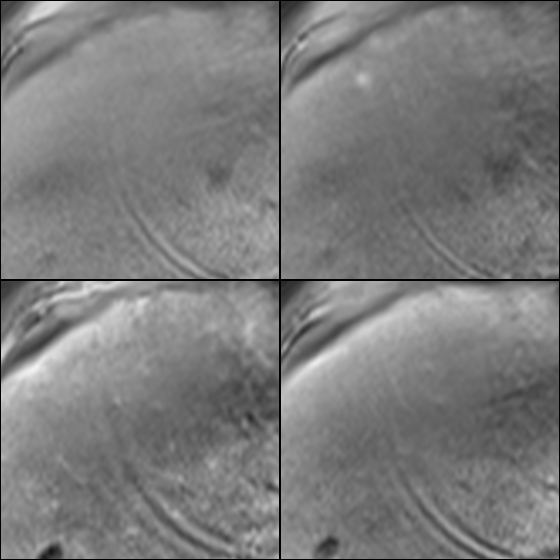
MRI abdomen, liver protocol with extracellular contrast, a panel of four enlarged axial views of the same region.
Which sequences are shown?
Tiles from left to right. Upper row: pre-contrast T1; arterial phase. Lower row: portal venous phase; delayed phase.
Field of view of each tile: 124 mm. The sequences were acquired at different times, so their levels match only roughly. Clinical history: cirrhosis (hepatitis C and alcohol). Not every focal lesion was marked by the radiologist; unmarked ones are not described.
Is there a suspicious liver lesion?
This patient had no HCC.